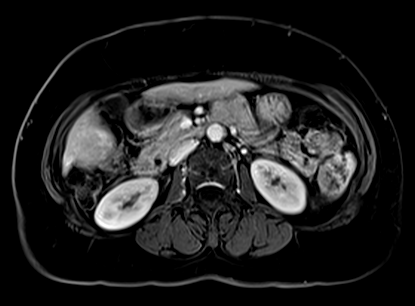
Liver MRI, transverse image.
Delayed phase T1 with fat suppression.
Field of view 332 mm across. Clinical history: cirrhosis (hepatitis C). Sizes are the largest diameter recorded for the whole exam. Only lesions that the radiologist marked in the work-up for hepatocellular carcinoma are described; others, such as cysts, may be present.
This image shows a lesion of 4.7 cm in segment 5. It is about isointense to the liver in the delayed phase. This slice passes off its center. An enhancing capsule in the delayed phase was recorded for this lesion. Washout in the delayed phase was recorded for this lesion and is subtle at most on this image.